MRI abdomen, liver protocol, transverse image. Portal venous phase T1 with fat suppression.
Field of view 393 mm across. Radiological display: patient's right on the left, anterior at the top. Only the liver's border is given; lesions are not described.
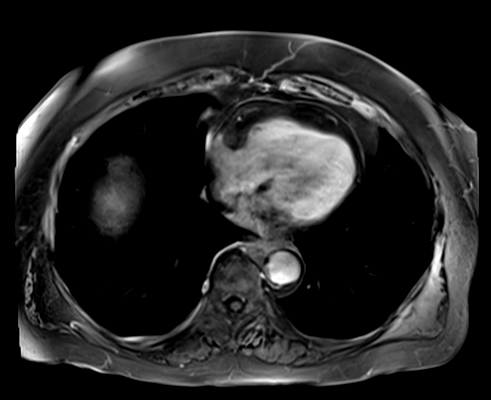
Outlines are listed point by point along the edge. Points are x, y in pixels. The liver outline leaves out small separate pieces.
The liver's border passes through 119,163 134,166 140,174 143,180 143,197 141,199 140,219 135,229 125,237 121,244 114,246 108,245 104,242 89,227 87,223 87,196 92,182 97,179 105,169 113,164.